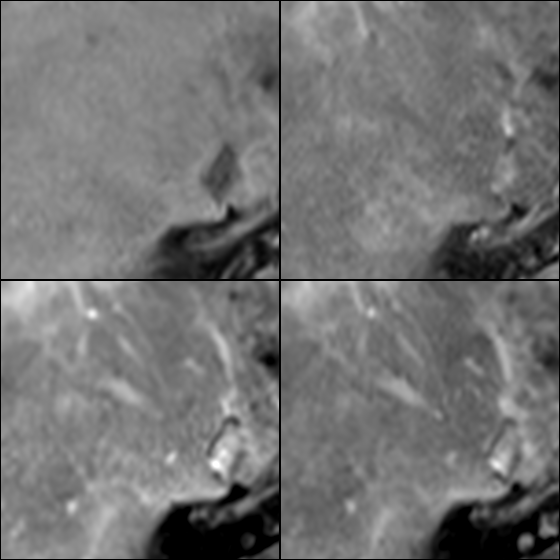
MRI abdomen, liver protocol with an extracellular gadolinium agent, a panel of four enlarged axial views of the same region.
Tiles from left to right. Upper row: pre-contrast T1; arterial phase. Lower row: portal venous phase; delayed phase.
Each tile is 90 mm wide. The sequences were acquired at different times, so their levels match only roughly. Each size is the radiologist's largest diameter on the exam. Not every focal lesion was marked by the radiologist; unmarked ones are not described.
No hepatocellular carcinoma was diagnosed in this patient. Known cirrhosis.